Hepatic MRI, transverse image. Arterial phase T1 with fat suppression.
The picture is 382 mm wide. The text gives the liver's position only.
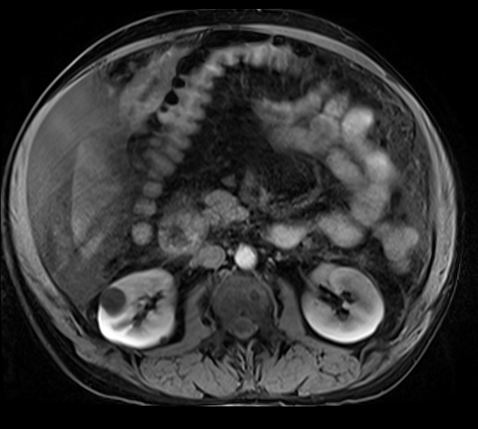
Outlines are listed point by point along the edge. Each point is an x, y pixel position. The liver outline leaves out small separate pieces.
The outline of the liver runs through (84, 145) (93, 149) (116, 187) (116, 199) (113, 204) (112, 212) (92, 246) (87, 250) (84, 247) (78, 231) (79, 172).